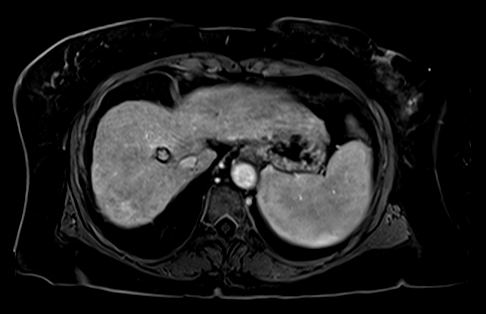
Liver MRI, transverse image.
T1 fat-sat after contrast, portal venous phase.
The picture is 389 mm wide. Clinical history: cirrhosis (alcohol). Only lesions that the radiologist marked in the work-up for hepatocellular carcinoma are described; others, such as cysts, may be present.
{"findings": "This image shows an 11 mm segment 8 lesion. It stays brighter than the liver in the portal venous phase (no washout) and shows no capsule.",
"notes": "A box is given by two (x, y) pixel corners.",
"position": "The lesion lies within (121, 202)-(129, 211). Box from a second reader's outline: (121, 203)-(129, 209)."}